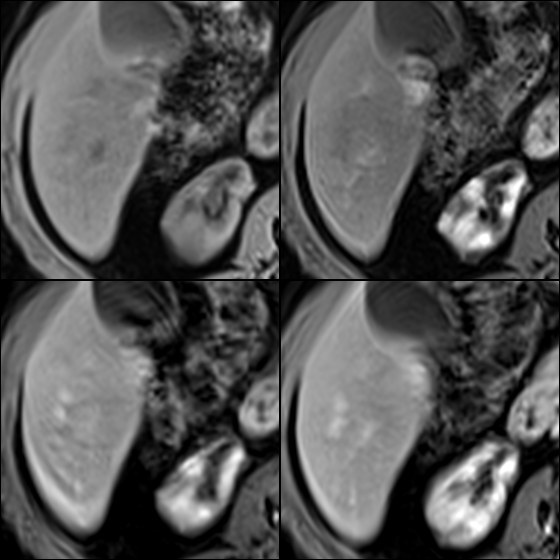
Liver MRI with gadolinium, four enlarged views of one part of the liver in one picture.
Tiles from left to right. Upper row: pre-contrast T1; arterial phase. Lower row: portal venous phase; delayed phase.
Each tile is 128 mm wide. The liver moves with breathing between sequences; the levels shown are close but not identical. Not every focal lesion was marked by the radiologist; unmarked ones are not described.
{"findings": "There is an 18 mm lesion in segment V. It is hypointense on pre-contrast T1. It enhances more than the liver in the arterial phase. It stays brighter than the liver in the portal venous phase (no washout) and has no enhancing capsule. It is brighter than the liver in the delayed phase. These views pass off its widest part.",
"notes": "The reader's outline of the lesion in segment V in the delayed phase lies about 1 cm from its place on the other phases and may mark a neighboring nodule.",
"impression": "18 mm segment V lesion. Major features: arterial phase hyperenhancement and washout. LI-RADS LR-5. Diagnosed as hepatocellular carcinoma on imaging."}